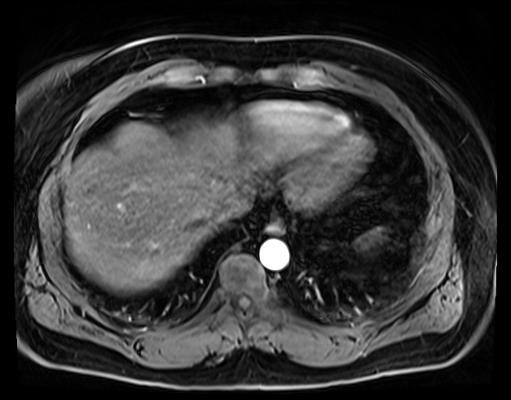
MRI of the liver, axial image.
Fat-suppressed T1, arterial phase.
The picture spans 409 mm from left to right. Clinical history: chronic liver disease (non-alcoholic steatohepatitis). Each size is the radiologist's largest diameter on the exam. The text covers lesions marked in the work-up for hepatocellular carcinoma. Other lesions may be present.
- Impression: This patient had no HCC.
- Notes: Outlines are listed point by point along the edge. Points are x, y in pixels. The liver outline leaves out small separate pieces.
The outline of the liver runs through (209, 121) (224, 121) (233, 124) (236, 134) (238, 156) (244, 173) (250, 182) (252, 192) (239, 203) (227, 206) (213, 221) (213, 230) (196, 242) (180, 262) (168, 274) (159, 280) (140, 288) (118, 289) (95, 279) (79, 257) (74, 243) (70, 222) (72, 188) (77, 165) (87, 154) (109, 141) (128, 125) (149, 124) (165, 128) (184, 128).